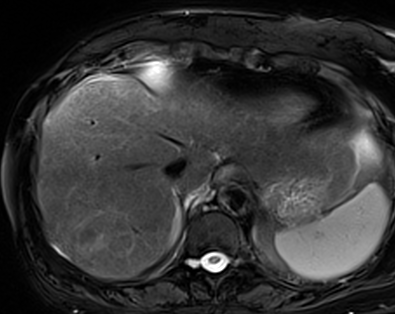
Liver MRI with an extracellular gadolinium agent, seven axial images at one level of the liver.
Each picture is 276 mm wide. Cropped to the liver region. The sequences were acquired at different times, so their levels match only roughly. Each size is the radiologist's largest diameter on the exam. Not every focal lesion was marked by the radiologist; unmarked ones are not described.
1. T2 fat-sat. A lesion of 30 mm in segment 7 is about isointense to the liver on T2.
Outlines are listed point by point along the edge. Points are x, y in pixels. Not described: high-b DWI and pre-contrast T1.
The outline of the lesion runs through 83,229 93,229 99,236 99,250 97,254 87,254 79,245 79,238.
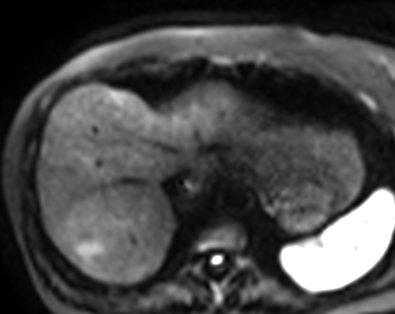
2. Diffusion-weighted, high b-value.
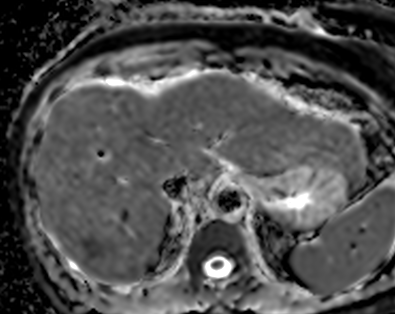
3. ADC map. The lesion has a lower ADC than the liver. The outline of the lesion runs through 87,238 98,238 101,241 103,245 103,253 98,258 89,256 89,251 83,243 83,240.
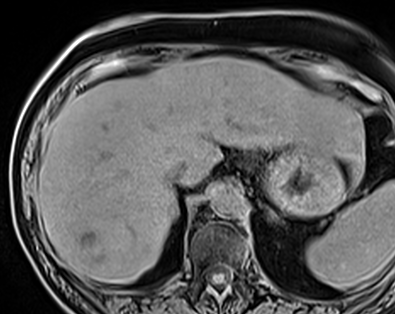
4. Pre-contrast T1 with fat suppression.
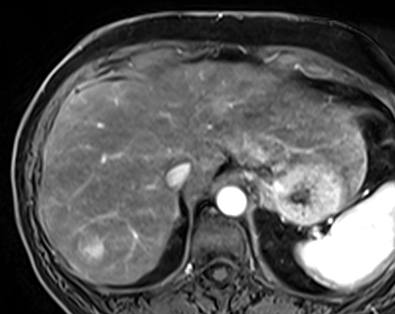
5. Fat-suppressed T1, arterial phase. The lesion shows arterial phase hyperenhancement. Outline of the lesion: 87,231 93,231 103,247 103,254 99,262 96,262 89,255 85,254 79,247 79,241 82,235.
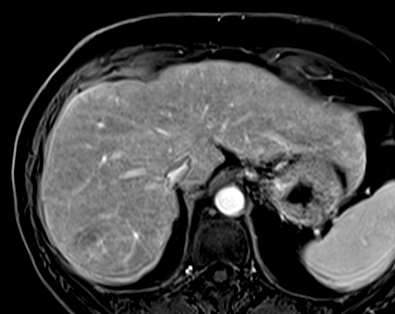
6. T1 fat-sat after contrast, portal venous phase. The lesion is darker than the liver in the portal venous phase (washout). Outline of the lesion: 84,232 92,232 100,236 100,240 107,255 108,263 93,262 80,254 79,237.
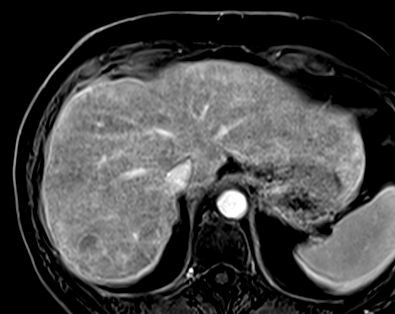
7. T1 fat-sat after contrast, delayed phase. The lesion is darker than the liver in the delayed phase (washout). Outline of the lesion: 88,235 98,237 100,246 103,249 103,261 100,263 84,258 79,253 79,242.
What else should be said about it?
The radiologist also recorded an enhancing capsule. It is cut away from its widest part on these views.
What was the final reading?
30 mm segment 7 lesion. Further features on the exam: fat in the lesion. LR-5 (definitely HCC). Diagnosed as hepatocellular carcinoma on imaging.